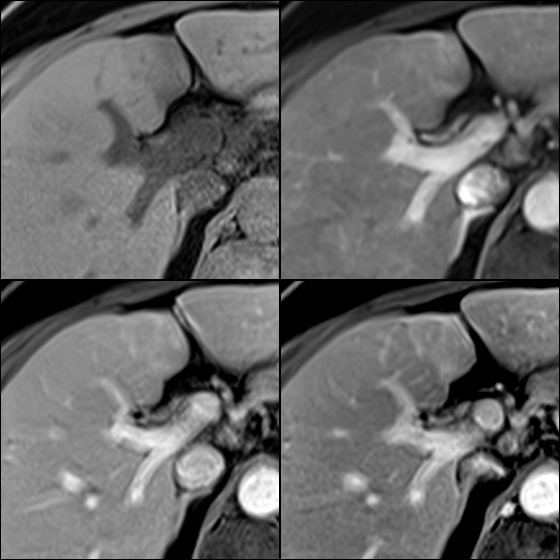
MRI of the liver with gadolinium, a panel of four enlarged axial views of the same region.
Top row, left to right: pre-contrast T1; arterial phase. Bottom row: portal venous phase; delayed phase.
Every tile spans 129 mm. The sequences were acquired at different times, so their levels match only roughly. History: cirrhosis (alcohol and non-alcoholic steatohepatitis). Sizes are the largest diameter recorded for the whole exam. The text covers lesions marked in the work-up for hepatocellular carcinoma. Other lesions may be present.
Conclusion: No hepatocellular carcinoma was diagnosed in this patient.